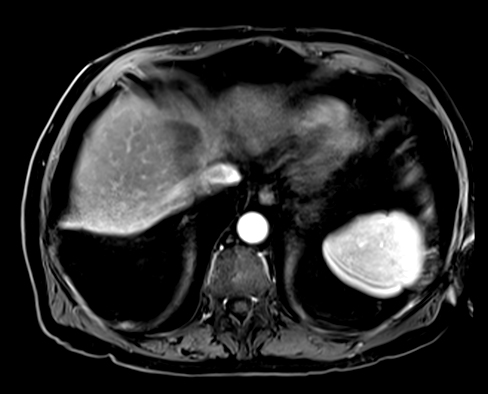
MRI abdomen, liver protocol, axial slice.
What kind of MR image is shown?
T1 fat-sat after contrast, delayed phase.
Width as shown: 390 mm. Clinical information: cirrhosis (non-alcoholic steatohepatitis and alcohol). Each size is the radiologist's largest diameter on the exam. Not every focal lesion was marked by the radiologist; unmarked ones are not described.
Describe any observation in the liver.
This patient had no HCC.